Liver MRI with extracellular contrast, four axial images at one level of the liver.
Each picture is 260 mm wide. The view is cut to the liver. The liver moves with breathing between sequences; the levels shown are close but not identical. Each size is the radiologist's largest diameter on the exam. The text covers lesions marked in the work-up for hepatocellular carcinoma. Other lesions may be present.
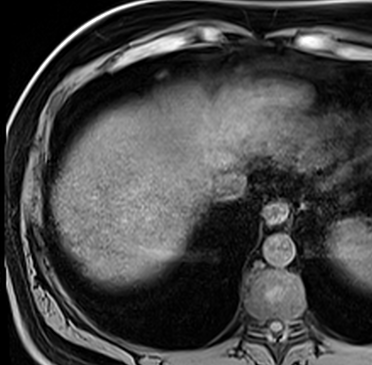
Image 1: Pre-contrast T1 with fat suppression. The 1.4 cm segment 8 nodule cannot be told from the liver on pre-contrast T1.
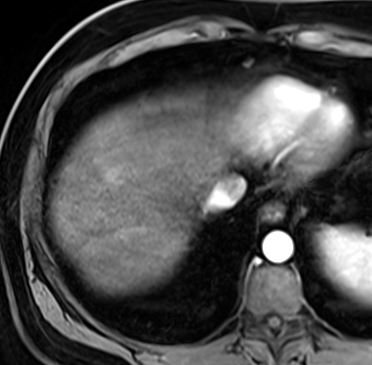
Image 2: T1 fat-sat after contrast, arterial phase. The nodule enhances more than the liver in the arterial phase.
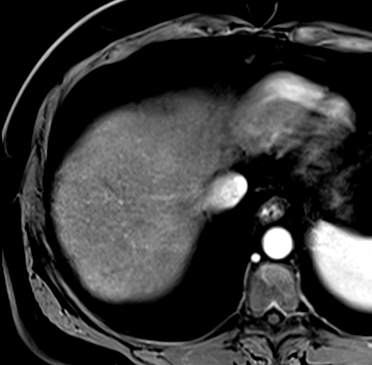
Image 3: Fat-suppressed T1, portal venous phase. The nodule has no correlate in the portal venous phase.
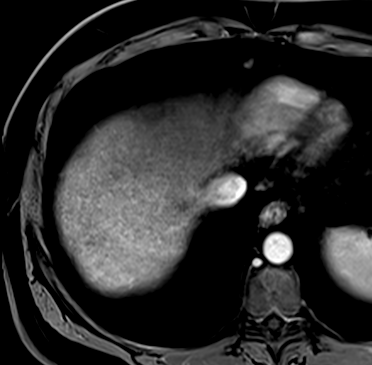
Image 4: Fat-suppressed T1, delayed phase. The nodule shows washout in the delayed phase and shows no capsule.
{"impression": "1.4 cm nodule in segment 8. LR-4 (probably HCC). The major features alone would give LR-5; the radiologist chose one step lower. The radiologist's working diagnosis was a dysplastic nodule."}